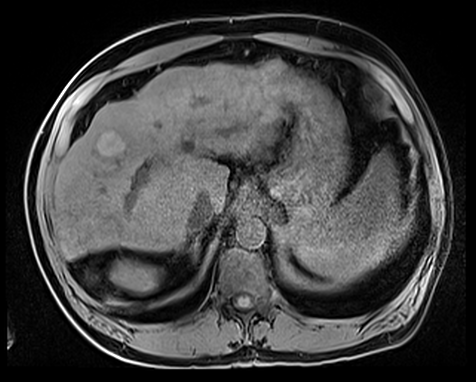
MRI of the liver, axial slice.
Fat-suppressed T1 before contrast.
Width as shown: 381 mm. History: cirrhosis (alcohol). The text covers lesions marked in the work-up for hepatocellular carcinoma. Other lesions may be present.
Description: There is a 28 mm observation in segment VIII. It is hyperintense on pre-contrast T1.
IMPRESSION: On the whole exam it was read as LI-RADS category LR-5 (definitely HCC). Diagnosed as hepatocellular carcinoma on imaging.